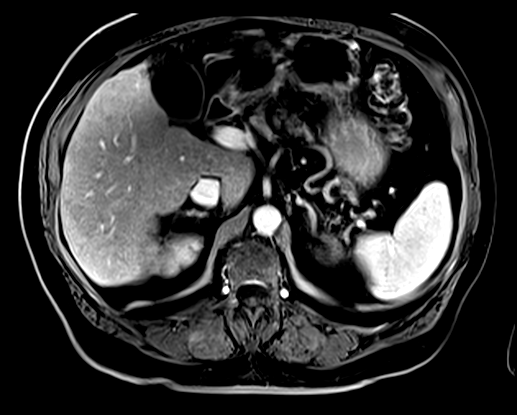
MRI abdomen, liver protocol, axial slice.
Fat-suppressed T1, portal venous phase.
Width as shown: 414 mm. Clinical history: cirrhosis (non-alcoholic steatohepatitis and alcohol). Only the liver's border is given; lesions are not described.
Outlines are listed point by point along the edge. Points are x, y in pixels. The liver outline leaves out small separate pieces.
Liver outline: 147,62 150,63 148,65 147,76 148,93 152,102 163,113 168,127 183,130 200,144 217,149 223,153 232,154 236,157 245,159 250,164 250,181 237,201 229,206 223,200 223,189 225,187 223,177 215,171 200,173 188,187 184,201 179,206 176,206 161,216 155,223 148,240 147,263 140,276 128,283 107,284 96,278 79,260 74,250 74,246 67,234 66,219 64,217 67,155 85,115 94,102 95,97 113,79 125,72 138,69 141,64 145,64.